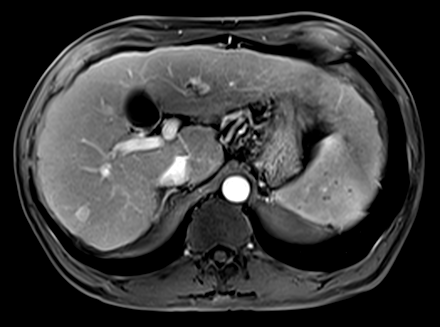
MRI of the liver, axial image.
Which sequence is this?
T1 fat-sat after contrast, portal venous phase.
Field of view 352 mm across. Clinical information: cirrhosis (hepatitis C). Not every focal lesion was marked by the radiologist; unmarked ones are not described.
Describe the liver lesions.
This image shows a 15 mm lesion in segment VII. It remains hyperintense to the liver in the portal venous phase without washout.
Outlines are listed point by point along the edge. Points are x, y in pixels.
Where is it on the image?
Outline of the lesion: (81, 206) (86, 206) (88, 208) (88, 217) (85, 220) (77, 220) (76, 217) (76, 211).
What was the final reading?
With all sequences, the radiologist's category is LI-RADS LR-5. Diagnosed as hepatocellular carcinoma on imaging.